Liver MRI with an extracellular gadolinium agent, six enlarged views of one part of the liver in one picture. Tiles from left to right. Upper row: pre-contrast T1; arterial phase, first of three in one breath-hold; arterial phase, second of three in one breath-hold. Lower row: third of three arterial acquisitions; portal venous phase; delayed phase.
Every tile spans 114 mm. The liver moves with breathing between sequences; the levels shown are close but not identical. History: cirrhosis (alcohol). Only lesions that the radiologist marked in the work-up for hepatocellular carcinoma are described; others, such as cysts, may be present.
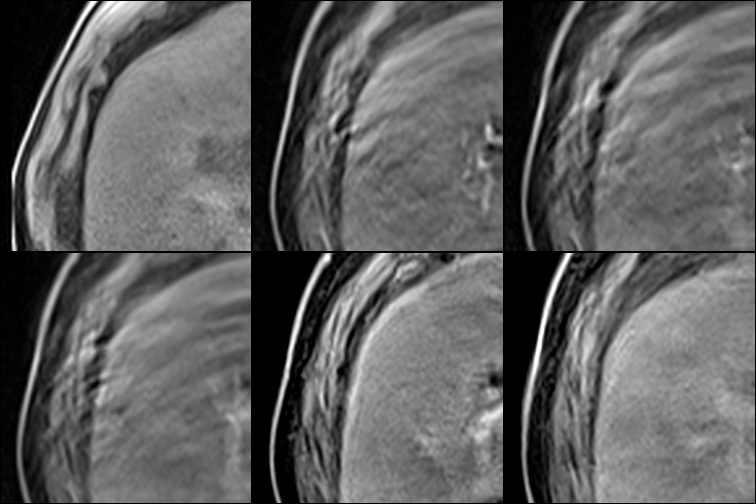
This patient had no HCC.